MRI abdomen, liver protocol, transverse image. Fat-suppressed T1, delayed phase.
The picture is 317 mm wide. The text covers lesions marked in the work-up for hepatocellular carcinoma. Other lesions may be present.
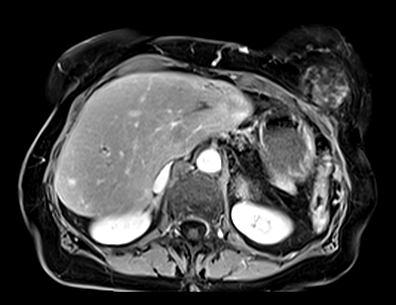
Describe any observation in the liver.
This image shows a lesion of 32 mm in the liver. It is about isointense to the liver in the delayed phase and is bordered by an enhancing capsule. It is cut away from its widest part here. The radiologist also recorded washout in the delayed phase, which is at most subtle on this image.